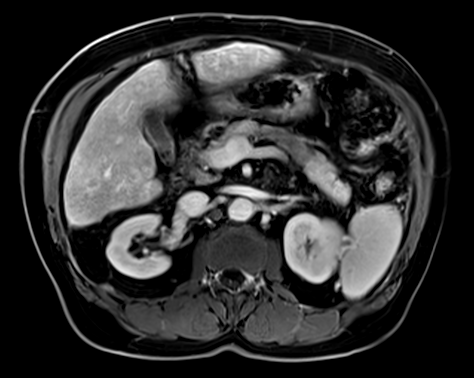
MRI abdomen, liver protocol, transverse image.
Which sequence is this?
Delayed phase T1 with fat suppression.
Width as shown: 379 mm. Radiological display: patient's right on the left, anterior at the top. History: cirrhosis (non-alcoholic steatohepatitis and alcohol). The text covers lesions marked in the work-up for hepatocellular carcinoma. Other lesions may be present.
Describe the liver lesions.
A 63 mm lesion in segments V, VI, VII and VIII is seen. It remains hyperintense to the liver in the delayed phase without washout and has no enhancing capsule. It is cut away from its widest part here.
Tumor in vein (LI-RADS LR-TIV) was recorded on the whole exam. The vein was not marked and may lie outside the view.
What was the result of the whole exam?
Tissue diagnosis: HCC.